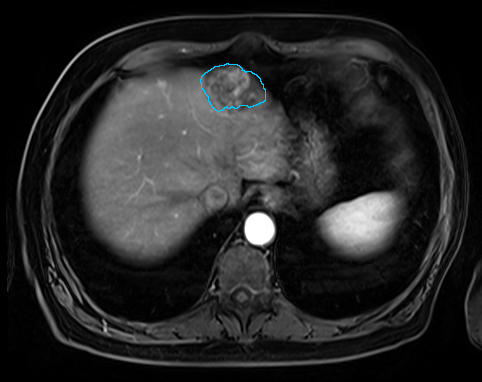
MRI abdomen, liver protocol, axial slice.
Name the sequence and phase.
T1 fat-sat after contrast, arterial phase.
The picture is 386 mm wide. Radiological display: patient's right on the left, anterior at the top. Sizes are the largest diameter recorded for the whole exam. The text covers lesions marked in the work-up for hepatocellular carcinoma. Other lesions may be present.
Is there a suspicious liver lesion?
Lesion of 6.2 cm in segments 2 and 3. It is darker than the liver in the arterial phase. This slice passes off its center. Arterial phase hyperenhancement was recorded for this lesion but is not obvious on this image.
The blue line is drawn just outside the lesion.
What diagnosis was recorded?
With all sequences, the radiologist's category is LI-RADS LR-5. Diagnosed as hepatocellular carcinoma on imaging.